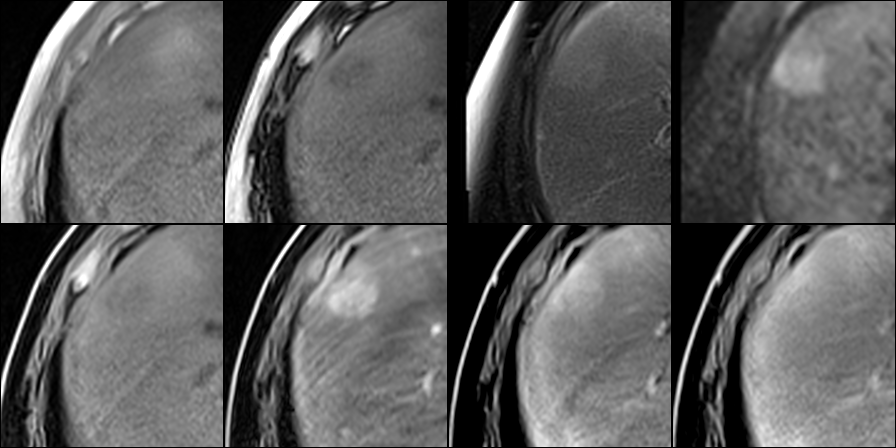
Liver MRI with gadolinium, eight enlarged views of one part of the liver in one picture.
Top row, left to right: in-phase T1; opposed-phase T1; fat-suppressed T2; high-b DWI. Bottom row: pre-contrast T1; arterial phase; portal venous phase; delayed phase.
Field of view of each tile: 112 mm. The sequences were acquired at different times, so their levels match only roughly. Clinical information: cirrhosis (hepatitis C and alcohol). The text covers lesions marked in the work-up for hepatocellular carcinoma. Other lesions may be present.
- Findings: A mass of 3.5 cm in segment VIII is seen. It is slightly brighter than the liver on T2. It has high signal on high b-value diffusion. It is about isointense to the liver on pre-contrast T1. It is hyperenhancing in the arterial phase. It is brighter than the liver in the portal venous phase and has no enhancing capsule. It is brighter than the liver in the delayed phase. The radiologist also recorded washout, which is hard to see on these views.
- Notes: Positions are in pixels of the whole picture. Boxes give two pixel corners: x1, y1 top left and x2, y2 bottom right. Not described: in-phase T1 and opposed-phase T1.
- Position: On the fat-suppressed T2 tile, the 35 mm mass in segment VIII lies within x1=551 y1=43 x2=603 y2=90.
- Impression: 3.5 cm segment VIII mass. Further features on the exam: fat in the lesion. LR-5, definitely HCC. Biopsy: well differentiated hepatocellular carcinoma. Another marked finding is a 9 mm nodule in segment VIII (LR-4, presumed dysplastic nodule).